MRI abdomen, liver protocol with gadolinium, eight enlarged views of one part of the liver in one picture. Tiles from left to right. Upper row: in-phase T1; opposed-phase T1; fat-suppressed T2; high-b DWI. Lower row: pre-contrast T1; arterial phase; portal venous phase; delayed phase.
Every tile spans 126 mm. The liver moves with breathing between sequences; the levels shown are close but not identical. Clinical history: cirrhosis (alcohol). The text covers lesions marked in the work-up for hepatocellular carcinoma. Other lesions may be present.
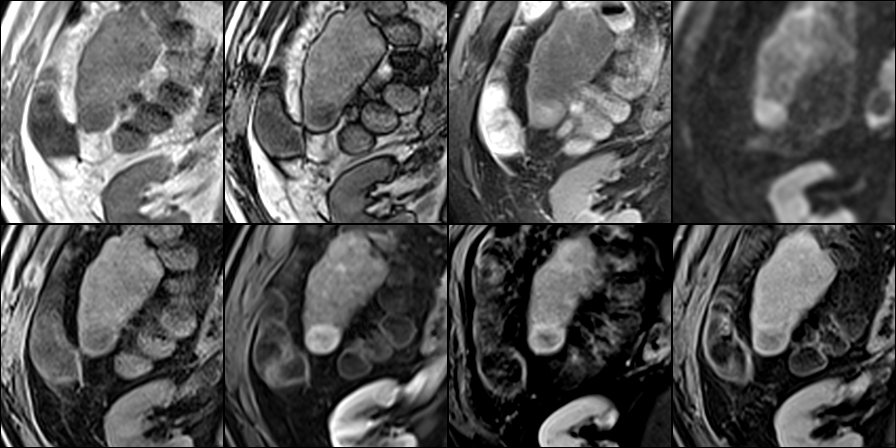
Findings: There is a lesion of 2.3 cm in segment VI. It has high signal on T2. It has high signal on high b-value diffusion. It is darker than the liver on pre-contrast T1. It enhances more than the liver in the arterial phase. It is darker than the liver in the portal venous phase (washout) and is bordered by an enhancing capsule. It washes out in the delayed phase.
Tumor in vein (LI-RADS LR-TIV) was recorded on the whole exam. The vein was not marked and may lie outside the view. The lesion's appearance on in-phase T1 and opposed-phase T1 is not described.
IMPRESSION: 2.3 cm lesion in segment VI. Recorded diagnosis: HCC.